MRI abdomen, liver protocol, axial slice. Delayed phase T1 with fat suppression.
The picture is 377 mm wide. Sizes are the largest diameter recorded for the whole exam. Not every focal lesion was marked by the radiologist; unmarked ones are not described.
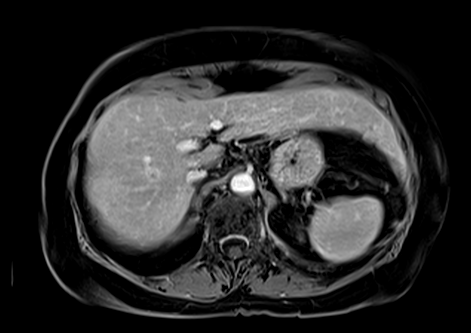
Description: This image shows a 16 mm segment 8 observation. It shows no washout in the delayed phase and is bordered by an enhancing capsule.